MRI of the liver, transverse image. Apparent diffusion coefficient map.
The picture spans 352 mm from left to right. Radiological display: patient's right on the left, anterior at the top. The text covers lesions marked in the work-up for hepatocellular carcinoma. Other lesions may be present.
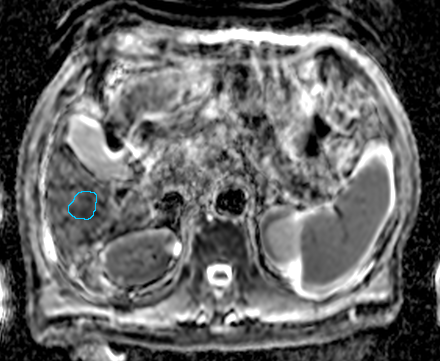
{"findings": "Mass of 3.0 cm in segment V. It can be seen on the ADC map.",
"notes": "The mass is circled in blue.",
"impression": "With all sequences, the radiologist's category is LR-5, definitely HCC. HCC by imaging criteria."}